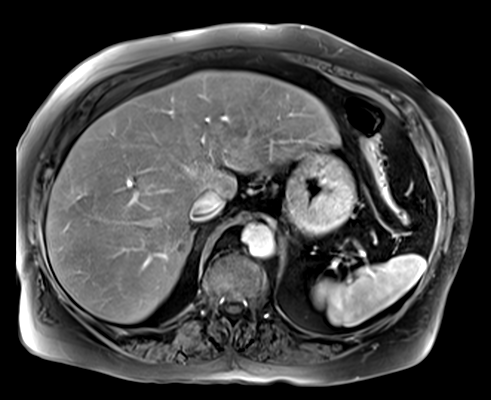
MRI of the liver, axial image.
Fat-suppressed T1, portal venous phase.
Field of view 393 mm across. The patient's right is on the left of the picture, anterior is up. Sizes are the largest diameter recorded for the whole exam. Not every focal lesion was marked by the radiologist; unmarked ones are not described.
Description: 13 mm segment 8 lesion. It has nearly the same signal as the liver in the portal venous phase and is bordered by an enhancing capsule. Washout in the portal venous phase was recorded for this lesion and is subtle at most on this image. 12 mm lesion in segment 6. It shows washout in the portal venous phase and is bordered by an enhancing capsule.
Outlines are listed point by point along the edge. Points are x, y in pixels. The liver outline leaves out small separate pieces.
Conclusion: Whole exam. The lesion in segment 8: LR-5, HCC by imaging. The lesion in segment 6: LR-5, HCC by imaging.
The liver's border passes through 219,72 255,72 267,78 291,81 303,87 324,108 325,115 337,130 340,145 313,153 300,154 281,166 242,174 241,184 236,190 236,195 228,200 224,208 205,226 198,227 198,234 183,273 161,308 144,321 107,321 92,310 86,309 77,303 49,269 46,215 55,184 56,168 73,143 78,140 98,115 111,105 128,102 149,90 157,89 180,78 200,74 217,74.